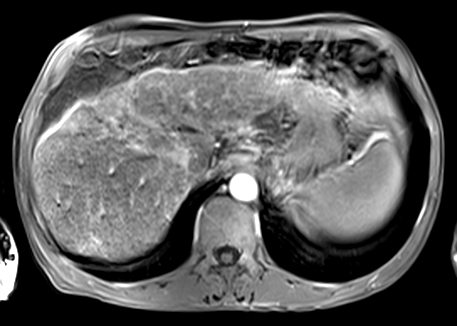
MRI abdomen, liver protocol, transverse image.
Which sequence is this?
T1 fat-sat after contrast, delayed phase.
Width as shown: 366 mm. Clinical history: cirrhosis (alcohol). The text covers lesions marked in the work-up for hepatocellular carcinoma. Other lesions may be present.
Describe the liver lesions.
No HCC was found on this exam.